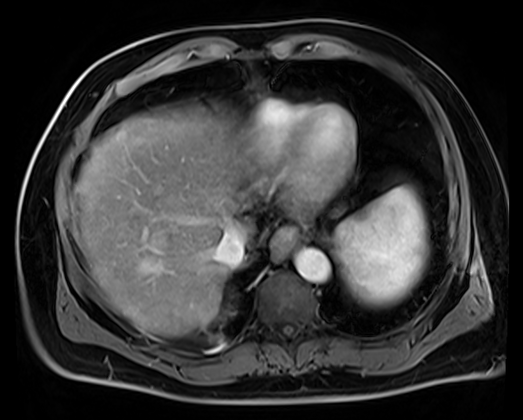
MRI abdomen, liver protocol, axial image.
T1 fat-sat after contrast, arterial phase.
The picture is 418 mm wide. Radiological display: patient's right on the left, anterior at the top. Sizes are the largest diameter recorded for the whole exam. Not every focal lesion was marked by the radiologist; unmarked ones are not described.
This image shows a lesion of 2.6 cm in segment VIII. It is brighter than the liver in the arterial phase. It is cut away from its widest part here.
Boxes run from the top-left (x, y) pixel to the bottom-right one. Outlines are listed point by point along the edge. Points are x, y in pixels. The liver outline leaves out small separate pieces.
The lesion lies within (152, 232) to (166, 250). With all sequences, the radiologist's category is LI-RADS LR-3. Recorded as a presumed dysplastic nodule; not diagnosed as HCC.
Liver outline: 183,109 195,109 207,114 227,113 230,116 231,143 234,153 235,175 231,191 230,208 216,222 207,244 207,258 209,263 214,268 223,269 220,275 216,297 207,311 194,321 179,327 160,328 136,315 122,300 102,270 96,257 90,235 88,173 96,153 120,133 158,116.